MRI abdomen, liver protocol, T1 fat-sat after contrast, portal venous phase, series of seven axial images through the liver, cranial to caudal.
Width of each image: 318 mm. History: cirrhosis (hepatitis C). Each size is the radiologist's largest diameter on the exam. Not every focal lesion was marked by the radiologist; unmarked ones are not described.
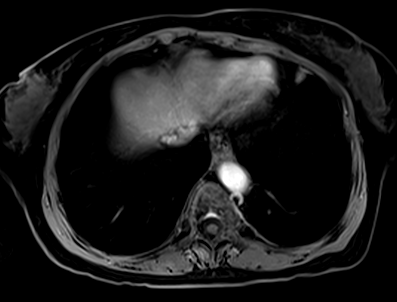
1.
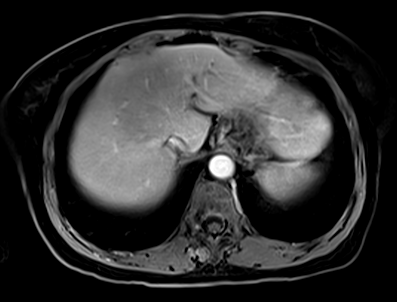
2.
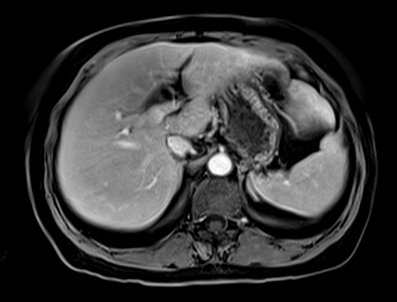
3.
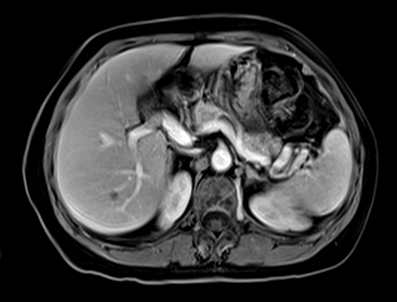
4. A 14 mm segment 6 lesion is darker than the liver in the portal venous phase (washout).
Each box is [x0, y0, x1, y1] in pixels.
Position of the lesion: [108, 191, 119, 200].
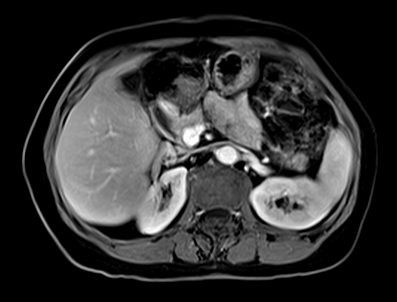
5.
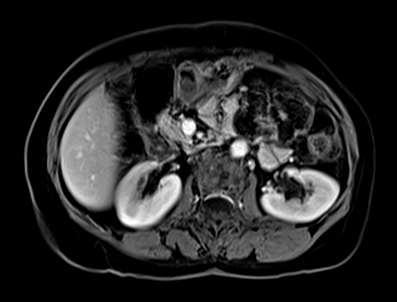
6.
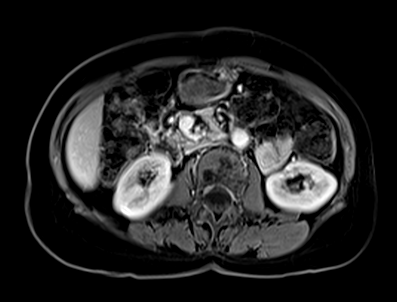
7.
One lesion marked on this exam: 14 mm segment 6 lesion, LR-M, biopsy-proven HCC. Recorded pattern: single tumor; Barcelona criteria: very early stage. Background liver as recorded for the exam: no cirrhotic distortion.